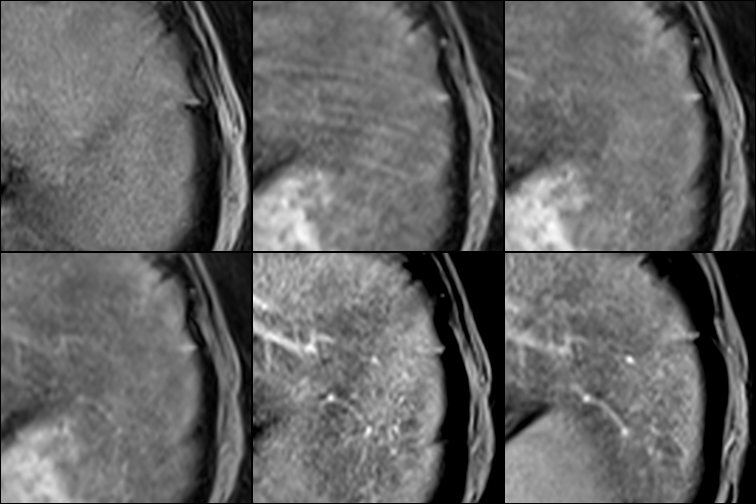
MRI of the liver with an extracellular gadolinium agent, six enlarged views of one part of the liver in one picture.
Tiles from left to right. Upper row: pre-contrast T1; first of three arterial acquisitions; second of three arterial acquisitions. Lower row: arterial phase, third of three in one breath-hold; portal venous phase; delayed phase.
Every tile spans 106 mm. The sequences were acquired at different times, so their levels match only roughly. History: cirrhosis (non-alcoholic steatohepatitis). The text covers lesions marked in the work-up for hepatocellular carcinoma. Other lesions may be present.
Conclusion: This patient had no HCC.